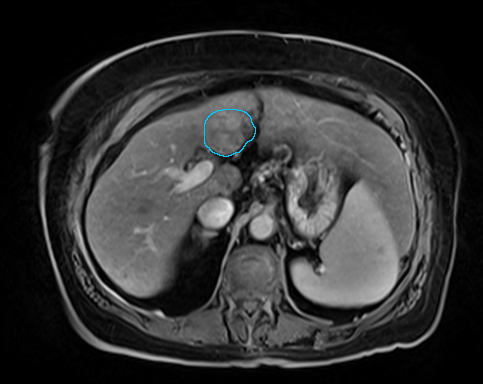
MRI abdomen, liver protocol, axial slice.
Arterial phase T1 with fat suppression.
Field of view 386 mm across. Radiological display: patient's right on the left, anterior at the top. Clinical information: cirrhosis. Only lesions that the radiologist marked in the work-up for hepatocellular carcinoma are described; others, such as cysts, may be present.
Description: 44 mm segment 4 lesion. It is hyperenhancing in the arterial phase.
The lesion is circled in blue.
Conclusion: On the whole exam it was read as LR-5, definitely HCC. HCC by imaging criteria.